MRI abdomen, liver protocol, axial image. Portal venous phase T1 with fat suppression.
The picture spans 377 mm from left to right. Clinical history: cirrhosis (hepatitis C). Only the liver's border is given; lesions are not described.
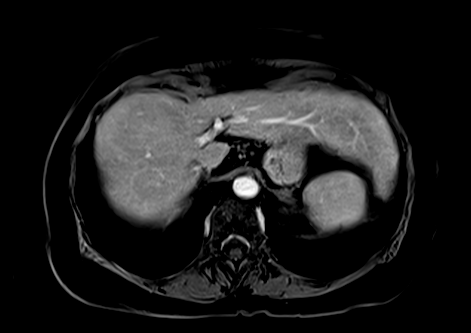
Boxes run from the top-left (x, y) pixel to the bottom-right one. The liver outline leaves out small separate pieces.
The liver lies within (97, 90) to (396, 224).